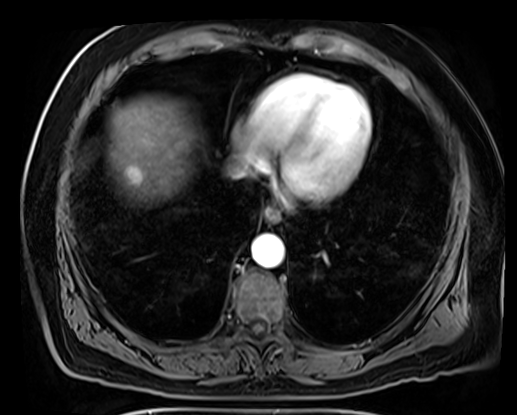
Hepatic MRI, T1 fat-sat after contrast, arterial phase, series of eight axial images through the liver, cranial to caudal.
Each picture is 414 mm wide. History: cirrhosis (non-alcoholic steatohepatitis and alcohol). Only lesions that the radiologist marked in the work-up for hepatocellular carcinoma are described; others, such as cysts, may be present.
(1/8) A 19 mm segment 8 lesion shows arterial phase hyperenhancement.
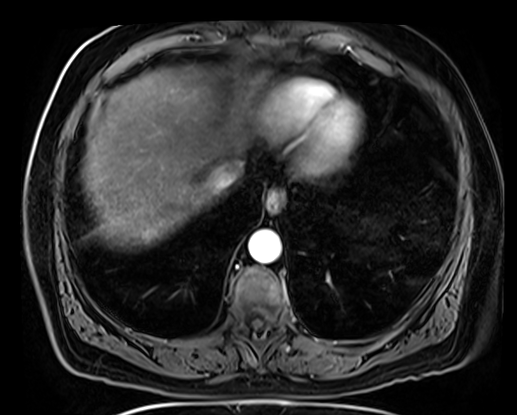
(2/8)
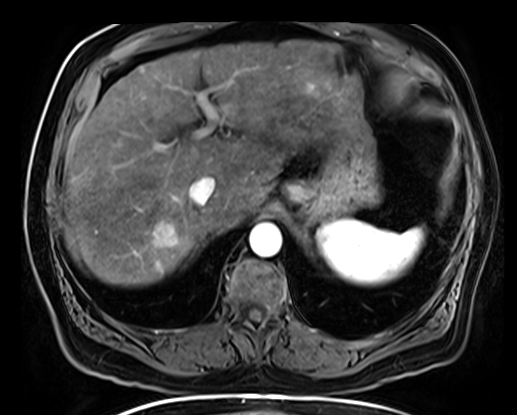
(3/8) A lesion of 28 mm in segment 7 is hyperenhancing in the arterial phase.
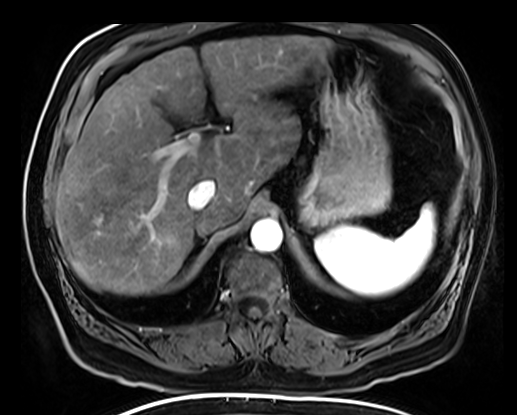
(4/8) A lesion of 12 mm in segment 7 is hyperenhancing in the arterial phase.
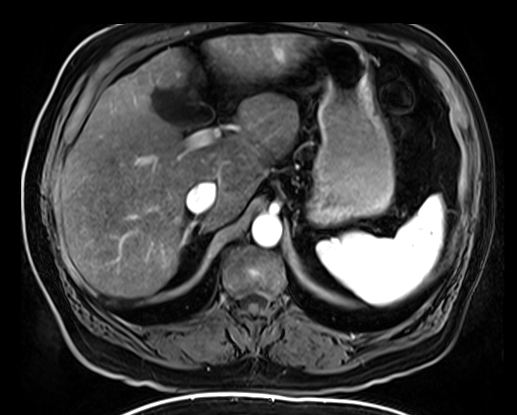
(5/8) A 12 mm segment 3 lesion shows arterial phase hyperenhancement.
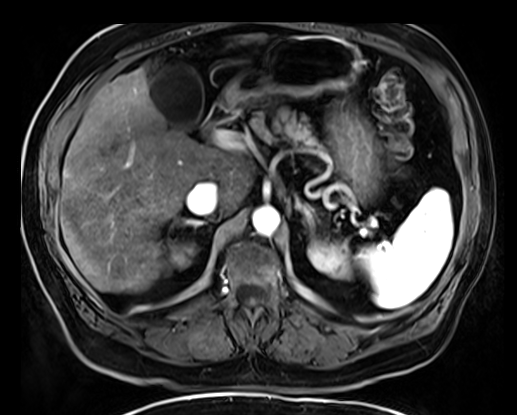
(6/8)
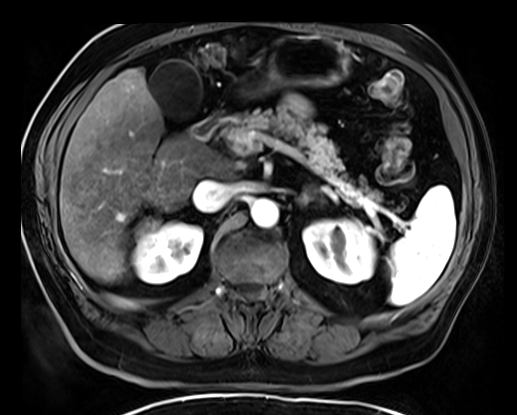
(7/8) A 12 mm segment 6 lesion is hyperenhancing in the arterial phase.
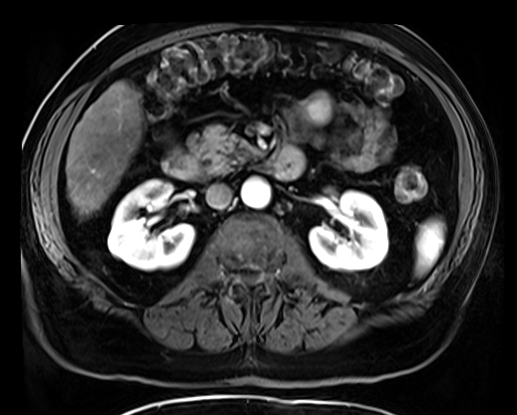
(8/8)
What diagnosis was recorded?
Five lesions marked on this exam: lesion of 19 mm in segment 8, LR-4, presumed dysplastic nodule; 12 mm lesion in segment 7, LR-3, presumed dysplastic nodule; 28 mm segment 7 lesion, LR-5, biopsy-proven HCC; lesion of 12 mm in segment 3, LR-5, HCC by imaging; 12 mm lesion in segment 6, LR-5, HCC by imaging. Recorded pattern: multiple tumors; Barcelona criteria: beyond early stage. The radiologist recorded extensive cirrhotic distortion and varices as a sign of portal hypertension.